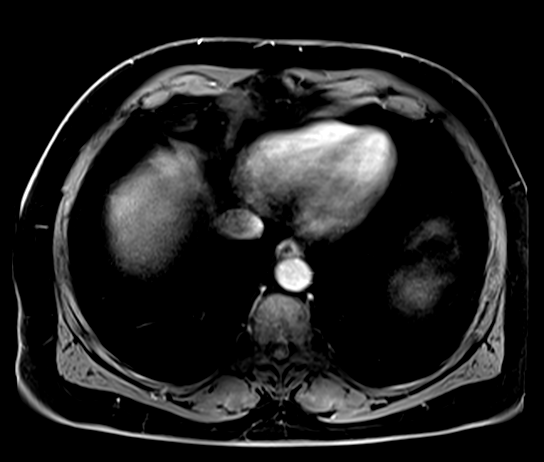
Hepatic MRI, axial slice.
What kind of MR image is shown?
Fat-suppressed T1, portal venous phase.
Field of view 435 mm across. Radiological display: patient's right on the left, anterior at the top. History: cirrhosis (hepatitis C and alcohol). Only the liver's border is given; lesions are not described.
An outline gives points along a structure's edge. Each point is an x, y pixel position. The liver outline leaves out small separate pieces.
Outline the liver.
The outline of the liver runs through (170, 143) (190, 143) (197, 148) (202, 156) (202, 175) (200, 178) (199, 188) (195, 196) (194, 212) (190, 219) (187, 231) (170, 258) (147, 276) (138, 276) (124, 269) (119, 264) (116, 254) (112, 248) (111, 229) (107, 218) (107, 197) (121, 178) (138, 168) (158, 150).